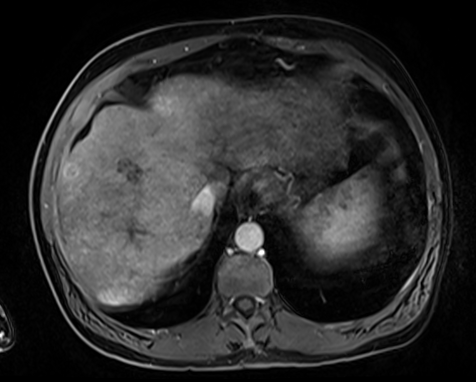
MRI of the liver, transverse image.
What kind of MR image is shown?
T1 fat-sat after contrast, arterial phase.
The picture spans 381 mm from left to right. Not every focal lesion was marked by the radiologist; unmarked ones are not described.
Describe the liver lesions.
This image shows a lesion of 15 mm in segment VIII. It is brighter than the liver in the arterial phase.
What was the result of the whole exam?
On the whole exam it was read as LI-RADS category LR-5 (definitely HCC). Diagnosed as hepatocellular carcinoma on imaging.